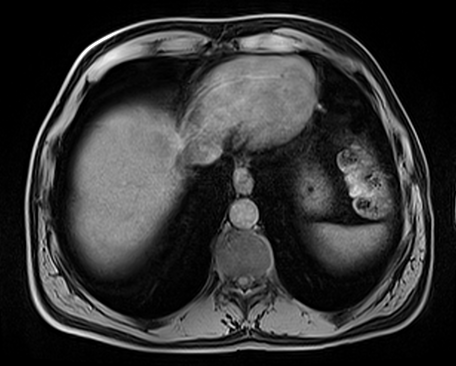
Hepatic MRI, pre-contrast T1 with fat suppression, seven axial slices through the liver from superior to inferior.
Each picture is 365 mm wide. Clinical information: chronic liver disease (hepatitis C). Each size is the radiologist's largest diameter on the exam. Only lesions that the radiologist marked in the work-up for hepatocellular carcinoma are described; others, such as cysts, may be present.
Image 1
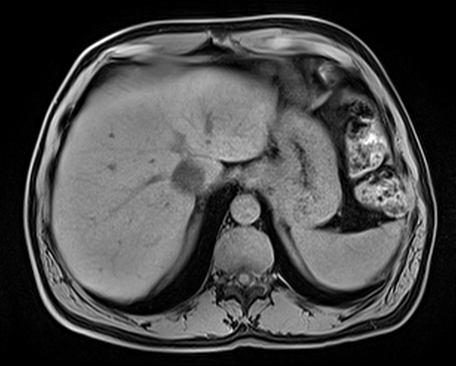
Image 2
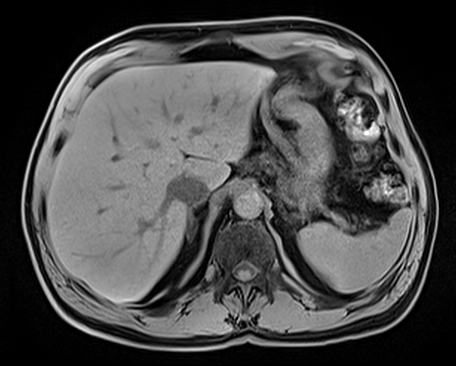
Image 3
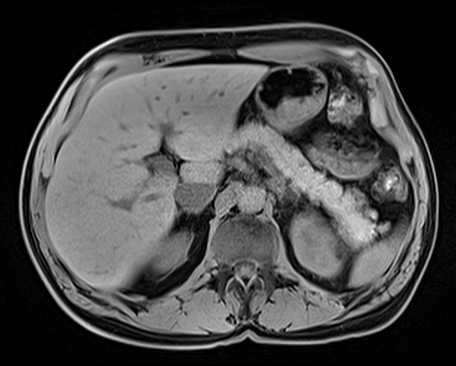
Image 4
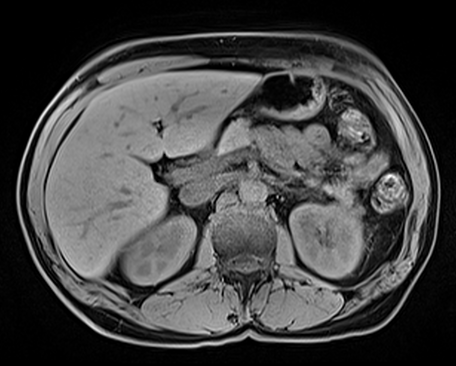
Image 5
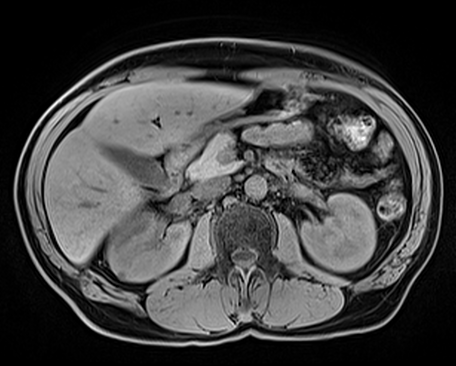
Image 6
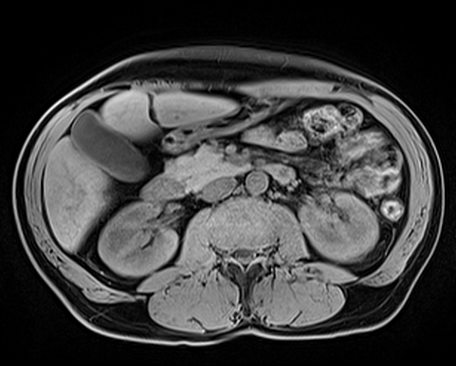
Image 7
- Impression: This patient had no HCC.